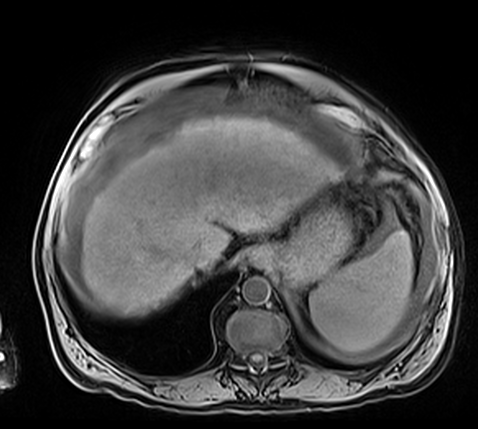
Liver MRI, axial image.
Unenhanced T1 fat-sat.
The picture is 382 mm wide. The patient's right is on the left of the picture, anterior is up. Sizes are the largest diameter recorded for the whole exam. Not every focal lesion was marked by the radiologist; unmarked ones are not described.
Description: There is an observation of 1.5 cm in segment 7. It is about isointense to the liver on pre-contrast T1.